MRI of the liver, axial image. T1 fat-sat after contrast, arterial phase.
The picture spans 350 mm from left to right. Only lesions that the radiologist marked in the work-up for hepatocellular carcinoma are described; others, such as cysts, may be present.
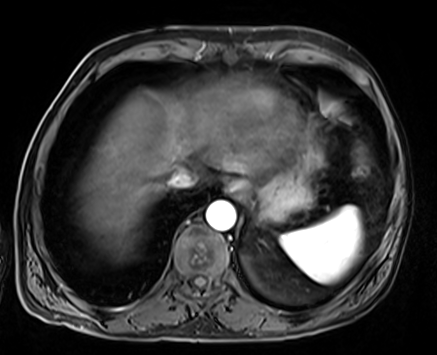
IMPRESSION: No hepatocellular carcinoma was diagnosed in this patient. No cirrhosis was recorded.
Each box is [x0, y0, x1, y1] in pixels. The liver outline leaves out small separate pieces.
The liver lies within [86, 80, 260, 257].